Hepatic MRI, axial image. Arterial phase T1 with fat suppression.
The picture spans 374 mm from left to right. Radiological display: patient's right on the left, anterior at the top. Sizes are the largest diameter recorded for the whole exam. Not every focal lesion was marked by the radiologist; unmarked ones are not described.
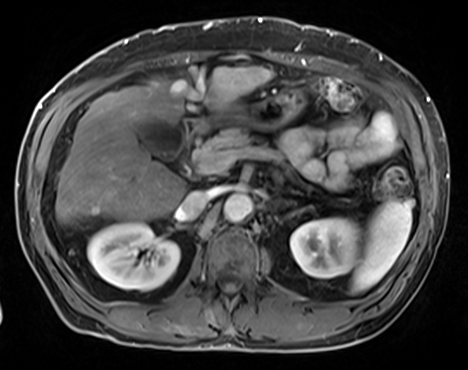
Description: There is a 1.0 cm observation in segment VI. It is brighter than the liver in the arterial phase.
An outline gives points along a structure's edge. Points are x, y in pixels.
The outline of the observation runs through (98, 206) (100, 209) (98, 214) (92, 214) (92, 208).
Summary: Reading of the full exam: LR-2 (probably benign). Final label: hemangioma.